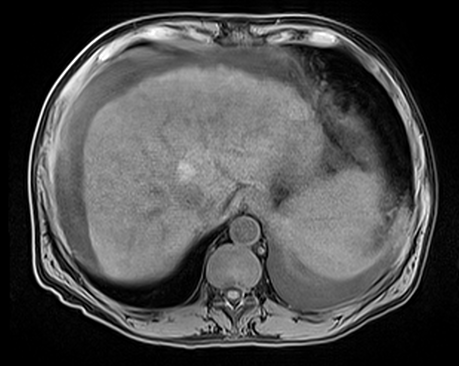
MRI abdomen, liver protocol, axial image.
Unenhanced T1 fat-sat.
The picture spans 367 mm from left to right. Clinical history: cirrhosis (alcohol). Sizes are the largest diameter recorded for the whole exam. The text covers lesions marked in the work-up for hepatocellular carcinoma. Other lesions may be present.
Description: A 28 mm segment 8 nodule is seen. It is hypointense on pre-contrast T1. There is a 24 mm nodule in segment 8. It is hyperintense on pre-contrast T1. This slice passes off its center.
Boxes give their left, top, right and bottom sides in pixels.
Position of the 28 mm nodule in segment 8: left=178, top=182, right=203, bottom=208. Position of the 24 mm nodule in segment 8: left=178, top=163, right=193, bottom=181.
Conclusion: Whole exam. The 28 mm nodule in segment 8: LR-5, biopsy-proven HCC. The 24 mm nodule in segment 8: LR-5, biopsy-proven HCC.